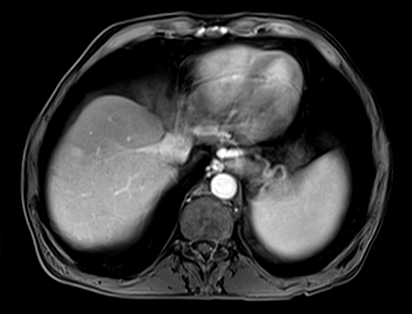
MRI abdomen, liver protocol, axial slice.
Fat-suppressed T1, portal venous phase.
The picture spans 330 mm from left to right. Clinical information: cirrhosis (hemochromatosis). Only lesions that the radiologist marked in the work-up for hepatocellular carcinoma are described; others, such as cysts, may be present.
- Findings: 12 mm segment 7 observation. It shows no washout in the portal venous phase and has no enhancing capsule.
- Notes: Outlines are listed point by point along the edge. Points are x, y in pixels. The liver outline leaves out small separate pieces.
The liver's border passes through 103,98 132,99 148,111 156,114 179,133 187,136 189,140 189,149 187,151 186,161 180,173 174,182 159,196 138,238 132,239 111,251 93,252 84,251 82,248 78,247 65,233 62,225 59,223 53,212 52,198 50,196 50,177 52,175 52,167 58,151 66,137 71,132 74,124 86,108 88,108 93,102.